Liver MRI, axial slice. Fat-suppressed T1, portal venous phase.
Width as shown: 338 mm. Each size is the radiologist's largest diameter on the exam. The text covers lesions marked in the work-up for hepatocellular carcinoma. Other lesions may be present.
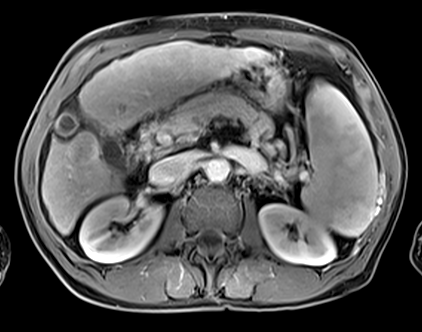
Reading: Nodule of 29 mm in segment V. It washes out in the portal venous phase and has an enhancing capsule.
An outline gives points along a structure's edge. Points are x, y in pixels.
Outline of the nodule: 86,132 89,132 95,137 96,158 85,166 75,165 68,159 68,144 69,141 71,141 77,135.